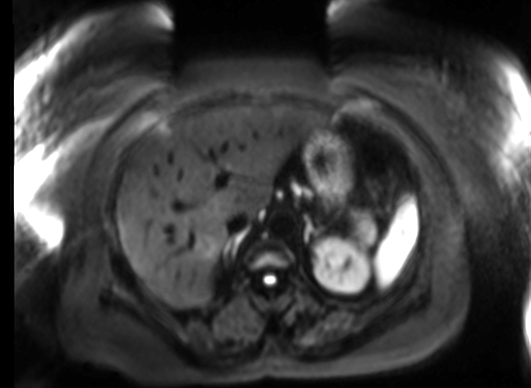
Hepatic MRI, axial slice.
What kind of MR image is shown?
DWI at high b-value, b600.
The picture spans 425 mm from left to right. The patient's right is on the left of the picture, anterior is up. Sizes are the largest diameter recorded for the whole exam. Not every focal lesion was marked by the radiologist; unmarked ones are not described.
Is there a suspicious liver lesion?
There is a 3.0 cm observation in segment 7. It is slightly brighter than the liver on high b-value diffusion. It is cut away from its widest part here.
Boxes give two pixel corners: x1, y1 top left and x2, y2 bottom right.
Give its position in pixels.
Position of the observation: x1=197 y1=237 x2=213 y2=256.
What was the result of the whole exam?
With all sequences, the radiologist's category is LR-5, definitely HCC. Biopsy: well differentiated hepatocellular carcinoma.